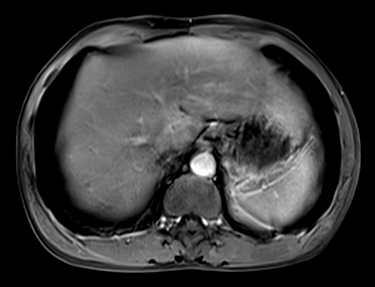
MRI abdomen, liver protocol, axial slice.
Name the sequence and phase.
Fat-suppressed T1, delayed phase.
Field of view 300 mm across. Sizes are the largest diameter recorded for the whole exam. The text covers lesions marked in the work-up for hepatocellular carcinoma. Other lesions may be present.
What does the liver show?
This image shows a 10 mm segment 7 observation. It washes out in the delayed phase. It is cut away from its widest part here.
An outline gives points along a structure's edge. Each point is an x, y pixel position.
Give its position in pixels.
The outline of the observation runs through (86, 181) (91, 183) (90, 187) (86, 187).
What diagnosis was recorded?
With all sequences, the radiologist's category is LR-5, definitely HCC. HCC by imaging criteria.